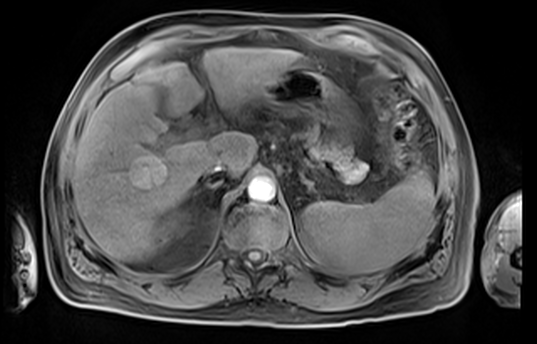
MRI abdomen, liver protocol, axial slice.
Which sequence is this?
Unenhanced T1 fat-sat.
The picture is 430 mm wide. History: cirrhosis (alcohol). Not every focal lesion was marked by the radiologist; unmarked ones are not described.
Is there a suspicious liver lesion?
This image shows an observation of 34 mm in segment V. It is brighter than the liver on pre-contrast T1.
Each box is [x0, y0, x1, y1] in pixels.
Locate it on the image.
Position of the observation: [129, 156, 167, 189].